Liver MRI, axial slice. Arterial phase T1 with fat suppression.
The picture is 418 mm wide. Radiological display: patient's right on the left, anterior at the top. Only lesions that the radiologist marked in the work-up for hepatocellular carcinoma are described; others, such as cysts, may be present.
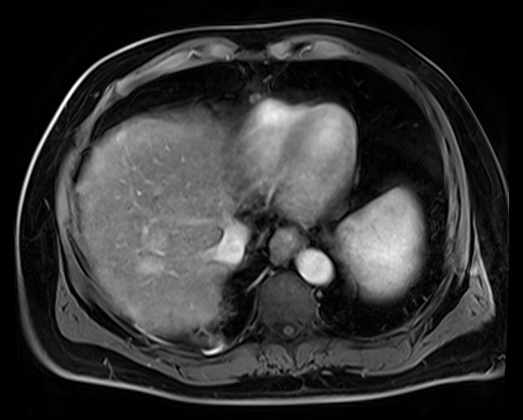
Reading: 26 mm nodule in segment 8. It is brighter than the liver in the arterial phase. It is cut away from its widest part here.
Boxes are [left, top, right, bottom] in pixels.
The nodule lies within [146, 233, 166, 250].
IMPRESSION: On the whole exam it was read as LR-3, intermediate probability of malignancy. The radiologist's working diagnosis was a dysplastic nodule.